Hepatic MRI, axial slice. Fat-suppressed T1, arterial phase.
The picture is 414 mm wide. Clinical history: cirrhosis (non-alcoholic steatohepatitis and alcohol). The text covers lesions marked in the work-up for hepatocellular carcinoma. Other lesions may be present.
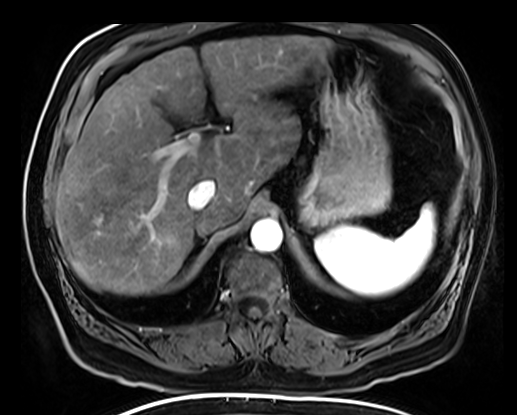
{"findings": "This image shows an observation of 1.2 cm in segment 7. It is hyperenhancing in the arterial phase.",
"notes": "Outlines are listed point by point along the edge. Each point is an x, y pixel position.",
"position": "Outline of the observation: 93,214 101,218 101,225 96,225 92,222."}